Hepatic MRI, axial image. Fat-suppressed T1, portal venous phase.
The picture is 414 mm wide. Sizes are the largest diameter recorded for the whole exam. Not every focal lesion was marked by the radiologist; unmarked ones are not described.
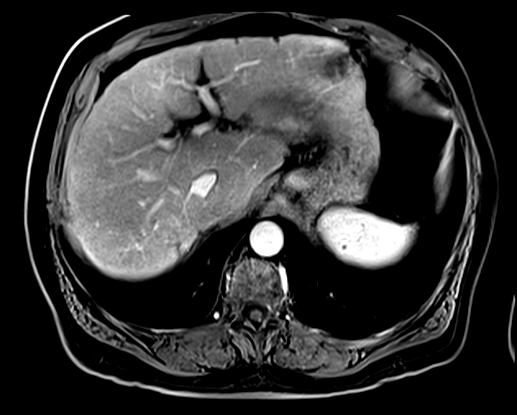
A 28 mm observation in segment VII is seen. It is partly darker than the liver in the portal venous phase (subtle washout) and shows no capsule. This slice passes off its center.
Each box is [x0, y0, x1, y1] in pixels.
Position of the observation: [156, 213, 173, 234].